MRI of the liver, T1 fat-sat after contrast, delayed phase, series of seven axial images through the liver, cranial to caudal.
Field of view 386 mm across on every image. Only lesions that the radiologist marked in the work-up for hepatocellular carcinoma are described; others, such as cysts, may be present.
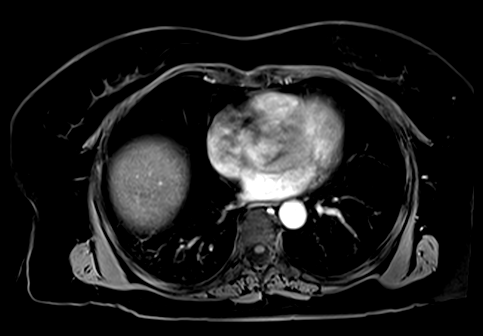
(1/7)
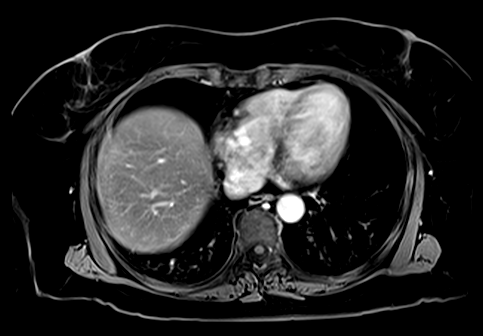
(2/7)
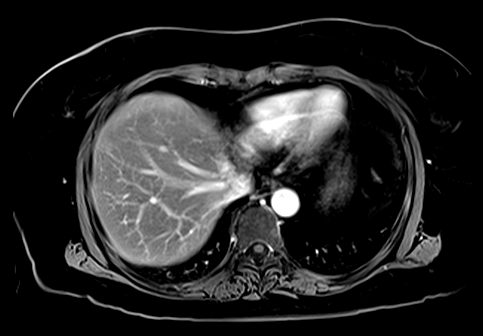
(3/7)
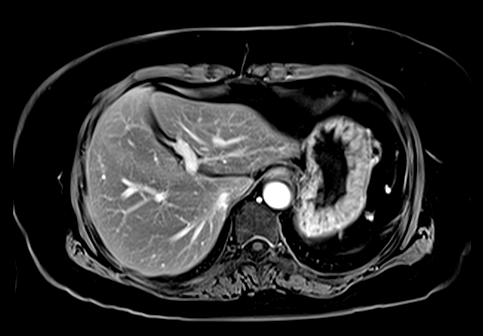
(4/7)
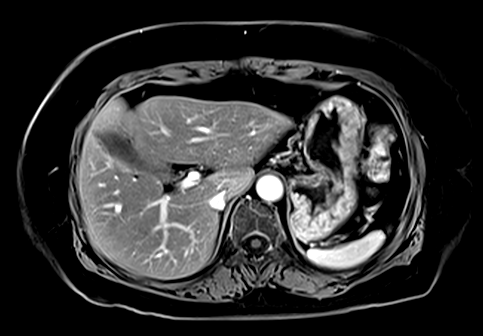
(5/7)
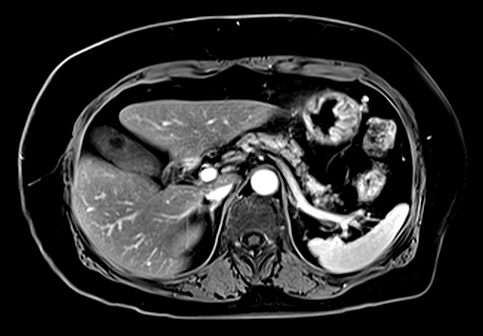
(6/7)
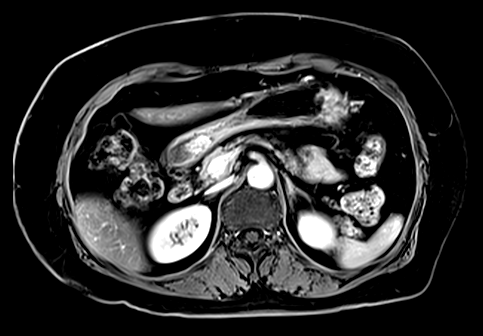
(7/7)
Impression: This patient had no HCC. No cirrhosis was recorded.